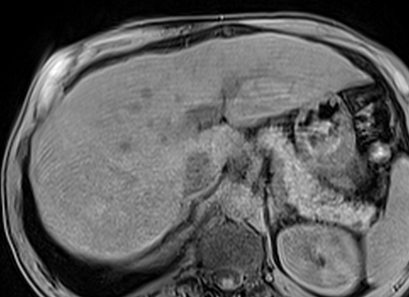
Liver MRI with gadolinium, one level of the liver on seven sequences.
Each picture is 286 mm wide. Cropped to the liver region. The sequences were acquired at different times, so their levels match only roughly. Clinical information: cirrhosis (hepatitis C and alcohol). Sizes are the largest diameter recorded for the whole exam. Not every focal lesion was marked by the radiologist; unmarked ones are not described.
Image 1 of 7: Unenhanced T1 fat-sat. The 11 mm lesion in segment 5 cannot be told from the liver on pre-contrast T1.
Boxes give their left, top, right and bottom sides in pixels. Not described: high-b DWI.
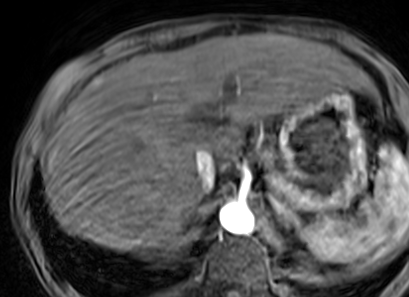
Image 2 of 7: Arterial phase T1 with fat suppression. The lesion is hyperenhancing in the arterial phase. The lesion lies within left=94, top=78, right=102, bottom=84.
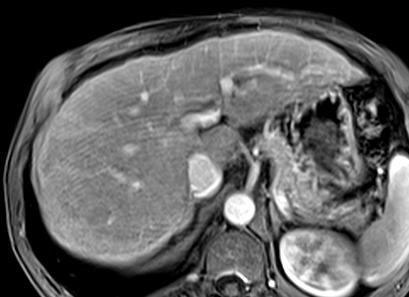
Image 3 of 7: Fat-suppressed T1, portal venous phase. The lesion cannot be told from the liver in the portal venous phase.
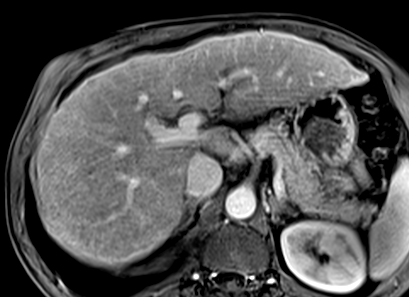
Image 4 of 7: Delayed phase T1 with fat suppression. The lesion is about isointense to the liver in the delayed phase and has an enhancing capsule. Position of the lesion: left=87, top=78, right=97, bottom=86.
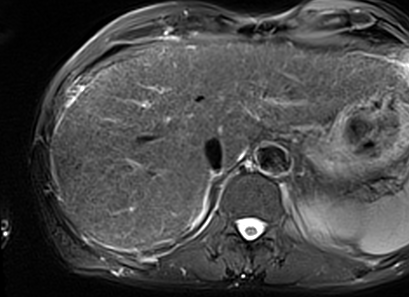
Image 5 of 7: T2 fat-sat. The lesion is not visible on T2.
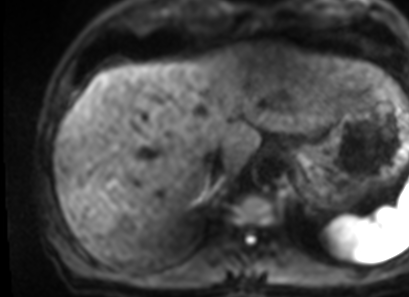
Image 6 of 7: Diffusion-weighted, high b-value, b800.
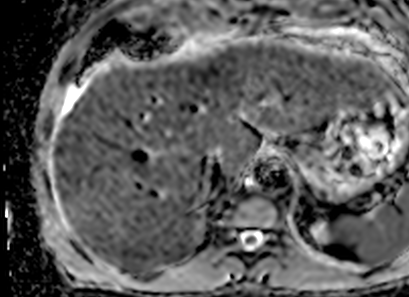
Image 7 of 7: ADC map. The lesion has no correlate on the ADC map.
- Findings: Washout in the delayed phase was recorded for this lesion and is subtle at most on these images. It is cut away from its widest part on these views.
- Impression: 11 mm segment 5 lesion. Major LI-RADS features recorded: arterial phase hyperenhancement, washout and an enhancing capsule. LI-RADS LR-5. HCC by imaging criteria.